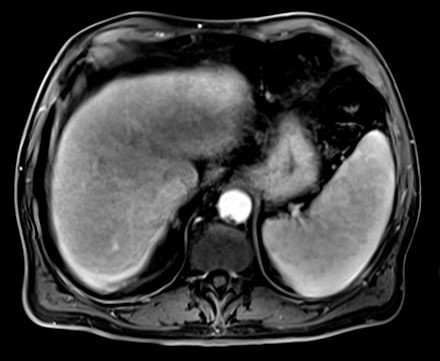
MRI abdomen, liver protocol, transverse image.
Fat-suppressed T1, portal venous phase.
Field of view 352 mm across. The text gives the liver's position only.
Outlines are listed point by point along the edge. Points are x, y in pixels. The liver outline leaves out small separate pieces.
Liver outline: 216,68 235,68 243,72 249,79 249,94 248,98 242,105 239,114 239,127 236,138 229,145 223,145 221,147 202,147 190,150 188,154 193,160 193,169 191,171 188,172 187,166 184,162 173,162 171,164 168,178 169,197 148,226 138,246 137,252 130,260 120,264 98,264 81,255 72,246 65,221 60,212 57,202 57,185 59,182 60,165 65,155 72,126 83,109 85,109 101,94 120,84 124,80 146,77 148,75 172,74 178,71 209,71.